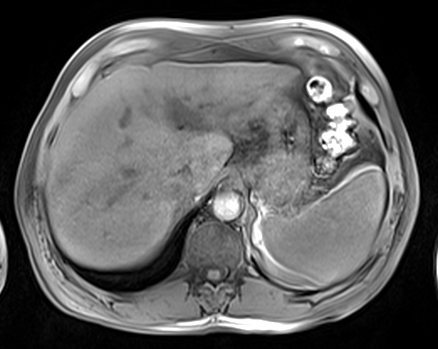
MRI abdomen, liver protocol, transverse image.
Fat-suppressed T1 before contrast.
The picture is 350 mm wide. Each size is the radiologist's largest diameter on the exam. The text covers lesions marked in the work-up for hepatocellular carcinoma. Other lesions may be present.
- Findings: 32 mm lesion in segment 7. It is hypointense on pre-contrast T1.
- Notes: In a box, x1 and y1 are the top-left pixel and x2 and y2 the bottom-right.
- Position: Position of the lesion: x1=163 y1=175 x2=195 y2=205.
- Impression: On the whole exam it was read as LI-RADS LR-5. Tissue diagnosis: moderately differentiated HCC.